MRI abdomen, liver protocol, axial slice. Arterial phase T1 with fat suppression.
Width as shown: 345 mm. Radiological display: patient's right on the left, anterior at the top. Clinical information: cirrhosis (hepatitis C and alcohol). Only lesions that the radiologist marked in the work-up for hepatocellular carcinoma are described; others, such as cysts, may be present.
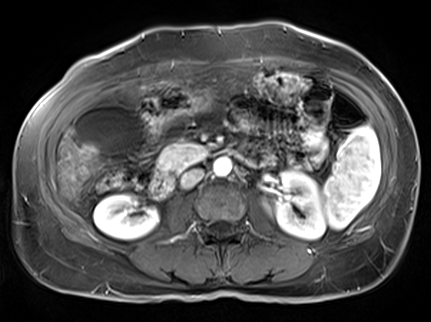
- Findings: This image shows an 18 mm segment 6 nodule. It can be seen in the arterial phase.
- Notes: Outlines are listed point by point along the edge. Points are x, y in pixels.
- Position: Outline of the nodule: (84, 146) (90, 146) (98, 149) (98, 156) (93, 159) (84, 159) (81, 155) (81, 150).
- Impression: With all sequences, the radiologist's category is LI-RADS LR-5. HCC by imaging criteria.